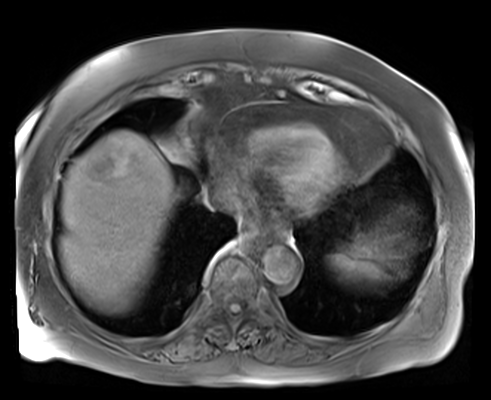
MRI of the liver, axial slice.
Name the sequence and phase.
Unenhanced T1 fat-sat.
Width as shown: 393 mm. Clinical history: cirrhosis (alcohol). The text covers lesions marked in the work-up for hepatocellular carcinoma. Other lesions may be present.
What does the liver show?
An observation of 57 mm in segment VIII is seen. It is about isointense to the liver on pre-contrast T1.
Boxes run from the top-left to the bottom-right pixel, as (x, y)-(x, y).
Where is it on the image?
The observation lies within (84, 135)-(138, 180).
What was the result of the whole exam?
With all sequences, the radiologist's category is LI-RADS LR-5. Diagnosed as hepatocellular carcinoma on imaging.